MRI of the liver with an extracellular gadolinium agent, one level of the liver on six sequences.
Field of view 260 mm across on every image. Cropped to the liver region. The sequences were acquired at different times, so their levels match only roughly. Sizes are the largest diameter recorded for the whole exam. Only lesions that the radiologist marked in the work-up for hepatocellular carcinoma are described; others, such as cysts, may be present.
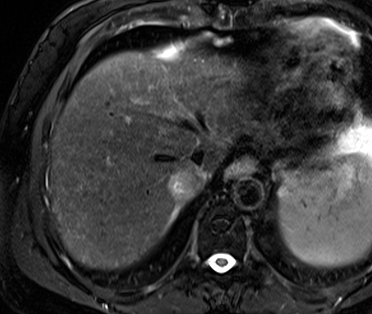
1. Fat-suppressed T2. A 32 mm mass in segment 7 has high signal on T2.
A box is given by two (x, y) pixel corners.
Bounding box of the mass: (169, 160)-(204, 201).
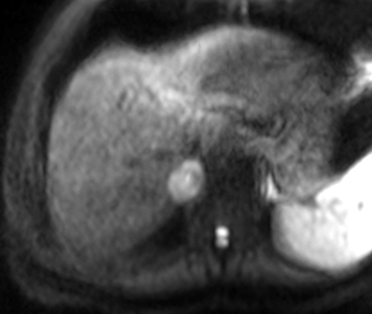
2. DWI at high b-value, b600. The mass has high signal on high b-value diffusion. Bounding box of the mass: (170, 161)-(205, 203).
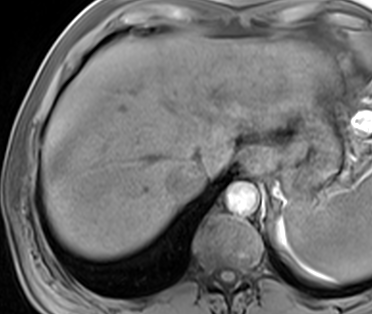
3. Fat-suppressed T1 before contrast. The mass is hypointense on pre-contrast T1. Position of the mass: (166, 166)-(205, 203).
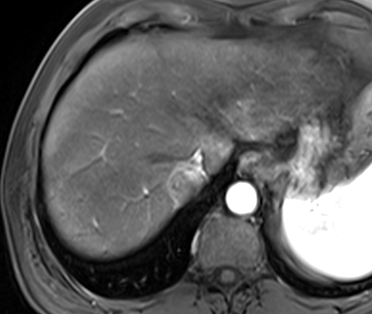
4. Fat-suppressed T1, arterial phase. The mass shows arterial phase hyperenhancement. The mass lies within (168, 168)-(207, 205).
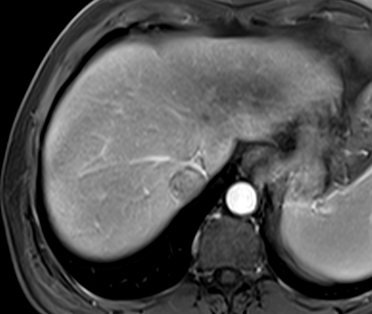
5. Portal venous phase T1 with fat suppression. The mass is darker than the liver in the portal venous phase (washout). The mass lies within (168, 163)-(208, 201).
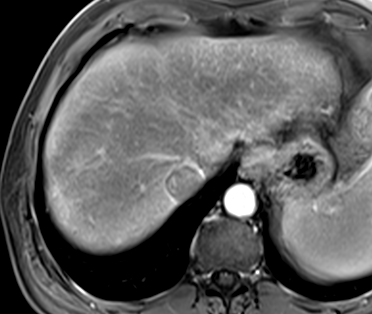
6. Fat-suppressed T1, delayed phase. The mass shows washout in the delayed phase and is bordered by an enhancing capsule. Position of the mass: (165, 165)-(205, 203).
{"impression": "Mass of 32 mm in segment 7. LI-RADS category LR-5 (definitely HCC). Tissue diagnosis: moderately differentiated HCC."}